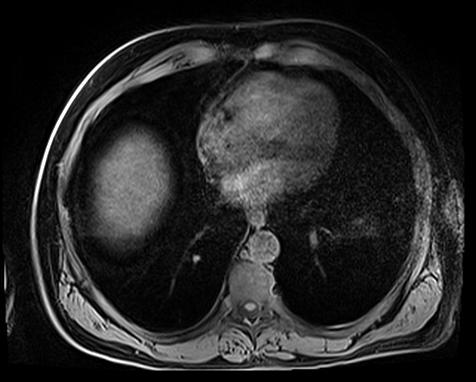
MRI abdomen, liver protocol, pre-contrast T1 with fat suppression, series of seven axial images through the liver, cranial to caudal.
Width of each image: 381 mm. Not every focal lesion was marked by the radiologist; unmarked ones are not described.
Image 1
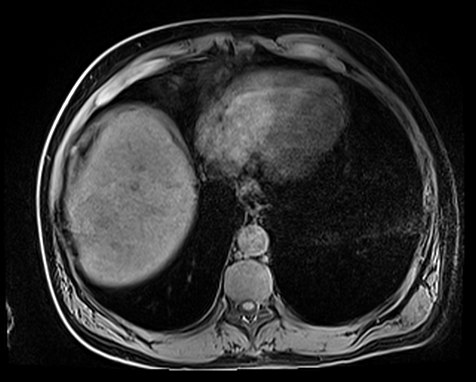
Image 2: An observation of 1.3 cm in segment VII is hypointense on pre-contrast T1.
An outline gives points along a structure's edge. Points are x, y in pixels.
Outline of the observation in segment VII: 113,241 118,242 122,246 120,251 114,251 111,248 111,242.
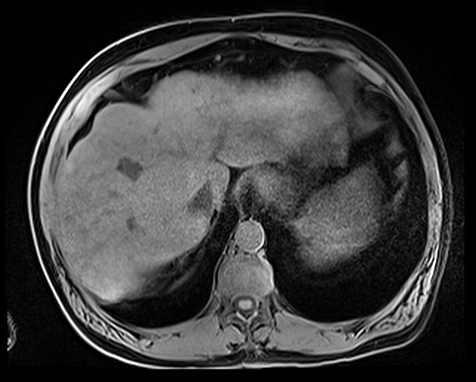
Image 3: A 1.5 cm observation in segment VIII is brighter than the liver on pre-contrast T1. The outline of the 15 mm observation in segment VIII runs through 70,160 74,163 76,169 73,172 65,172 64,164.
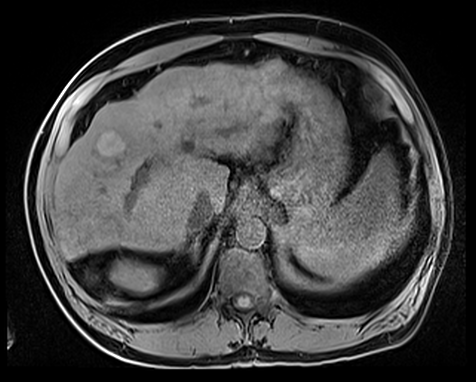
Image 4: A 2.8 cm observation in segment VIII is hyperintense on pre-contrast T1. Outline of the 28 mm observation in segment VIII: 108,130 113,130 120,137 123,143 123,150 113,156 107,156 98,150 98,139 102,133.
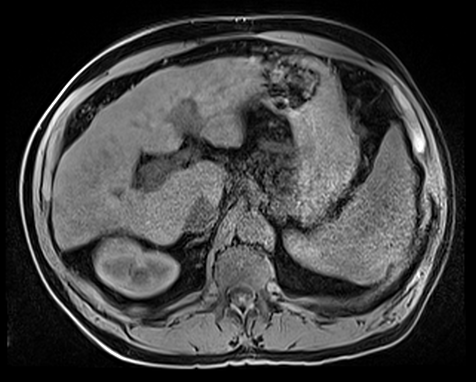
Image 5
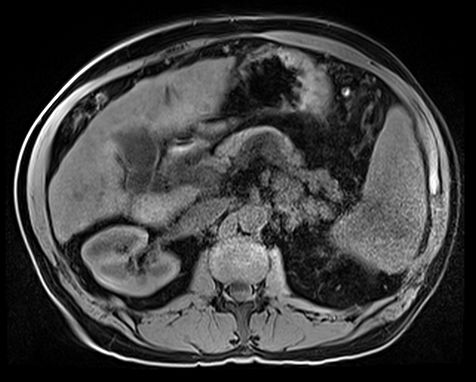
Image 6
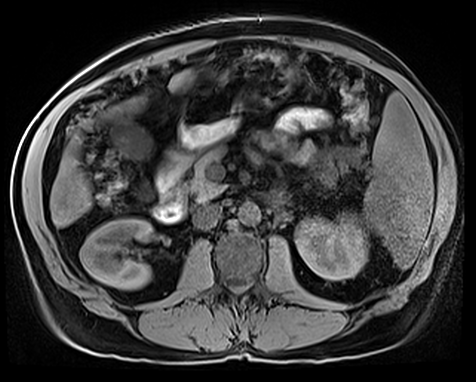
Image 7
- Impression: Marked on the whole exam (three): 1.5 cm observation in segment VIII, LR-5, HCC by imaging; 2.8 cm observation in segment VIII, LR-5, HCC by imaging; 1.3 cm observation in segment VII, LR-2, hemangioma. Recorded pattern: multiple tumors; Barcelona criteria: early stage. Background: cirrhosis. Background liver as recorded for the exam: mild cirrhotic distortion and varices as a sign of portal hypertension.